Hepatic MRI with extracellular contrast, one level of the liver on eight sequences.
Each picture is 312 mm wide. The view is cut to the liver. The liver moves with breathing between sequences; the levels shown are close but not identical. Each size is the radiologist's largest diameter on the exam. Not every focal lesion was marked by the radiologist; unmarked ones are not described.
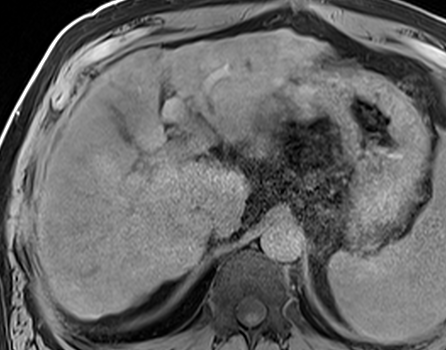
(1/8) Unenhanced T1 fat-sat. An observation of 18 mm in segment V is brighter than the liver on pre-contrast T1.
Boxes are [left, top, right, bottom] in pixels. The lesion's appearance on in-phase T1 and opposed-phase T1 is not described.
Bounding box of the observation: [94, 157, 113, 173].
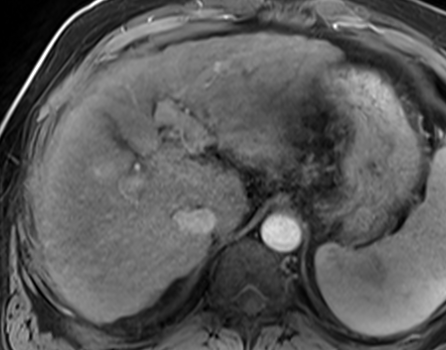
(2/8) T1 fat-sat after contrast, arterial phase. The observation is hyperintense in the arterial phase. The observation lies within [95, 160, 112, 175].
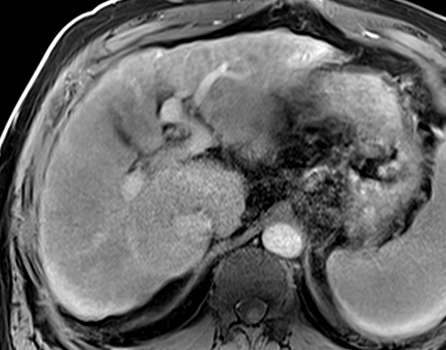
(3/8) T1 fat-sat after contrast, portal venous phase. The observation cannot be told from the liver in the portal venous phase.
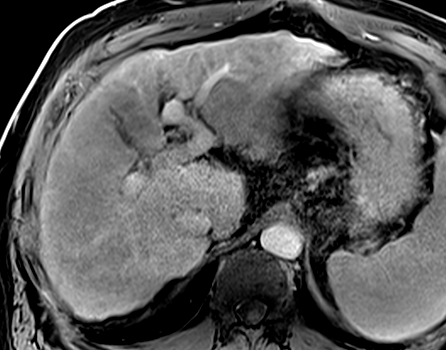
(4/8) T1 fat-sat after contrast, delayed phase. The observation has no correlate in the delayed phase.
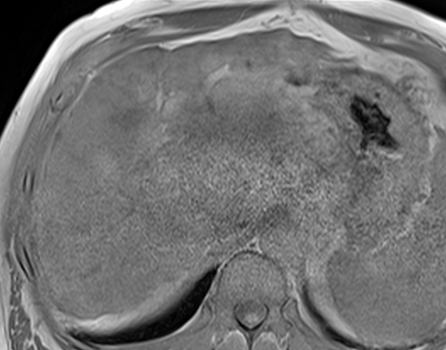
(5/8) In-phase T1.
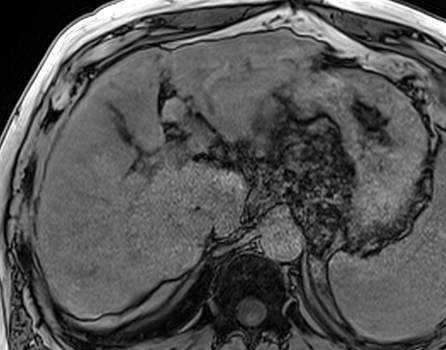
(6/8) T1 out-of-phase.
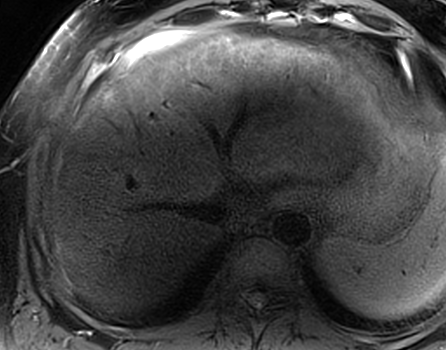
(7/8) T2 with fat suppression. The observation has no correlate on T2.
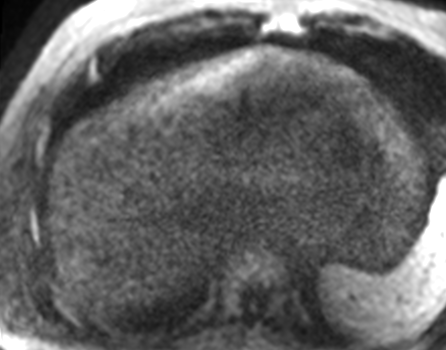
(8/8) DWI at high b-value, b800. The observation has no correlate on high b-value diffusion.
LR-3, intermediate probability of malignancy. Tissue diagnosis: well differentiated HCC.